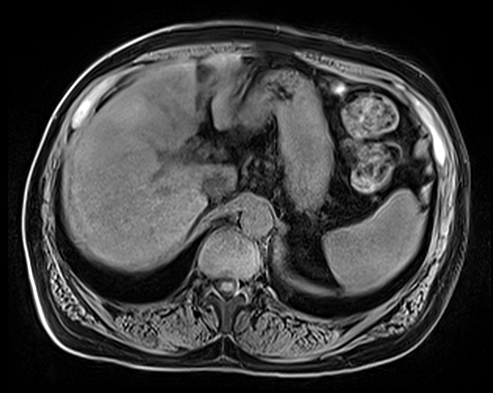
MRI of the liver, axial image.
Fat-suppressed T1 before contrast.
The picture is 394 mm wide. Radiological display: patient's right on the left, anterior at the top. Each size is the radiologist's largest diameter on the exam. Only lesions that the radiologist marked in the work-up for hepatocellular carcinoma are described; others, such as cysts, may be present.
FINDINGS: There is a 35 mm segment VIII lesion. It has nearly the same signal as the liver on pre-contrast T1. It is cut away from its widest part here.
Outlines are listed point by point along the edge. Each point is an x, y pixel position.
The outline of the lesion runs through 102,118 112,118 112,120 120,128 120,133 117,135 96,134 97,124.
IMPRESSION: With all sequences, the radiologist's category is LI-RADS category LR-5 (definitely HCC). Biopsy showed well differentiated hepatocellular carcinoma.